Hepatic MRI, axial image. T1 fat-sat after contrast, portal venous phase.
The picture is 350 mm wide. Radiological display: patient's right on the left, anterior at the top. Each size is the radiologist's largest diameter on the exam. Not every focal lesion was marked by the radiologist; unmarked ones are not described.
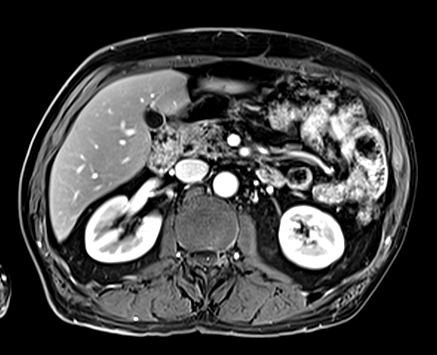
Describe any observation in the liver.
No hepatocellular carcinoma was diagnosed in this patient. No cirrhosis was recorded.
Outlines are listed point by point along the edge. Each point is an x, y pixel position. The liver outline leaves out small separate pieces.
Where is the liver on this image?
The liver's border passes through 157,72 176,72 181,74 184,77 184,89 188,97 187,102 172,113 162,110 154,101 150,101 144,106 141,111 141,117 147,133 147,153 145,159 132,175 113,185 89,202 74,218 64,237 59,239 54,230 50,213 50,184 57,158 74,127 89,105 106,88 110,87 115,82 123,78 138,77 141,75 155,74. Another part of it: 205,81 229,82 240,85 243,88 239,90 231,90 224,87 209,87 204,84.